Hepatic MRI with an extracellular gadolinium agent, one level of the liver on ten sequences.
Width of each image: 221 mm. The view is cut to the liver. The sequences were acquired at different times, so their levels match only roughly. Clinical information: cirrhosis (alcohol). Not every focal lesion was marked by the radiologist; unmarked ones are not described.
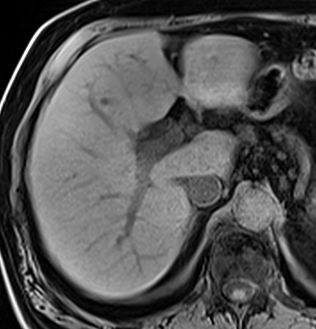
1. Pre-contrast T1 with fat suppression. A 62 mm mass in segments 2 and 3 is hypointense on pre-contrast T1.
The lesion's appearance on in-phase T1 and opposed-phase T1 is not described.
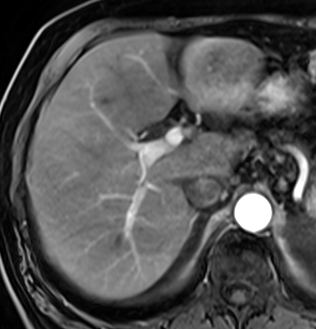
2. First of three arterial acquisitions.
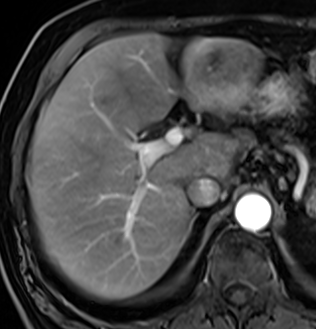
3. Arterial phase, second of three in one breath-hold. The mass is darker than the liver in the arterial phase.
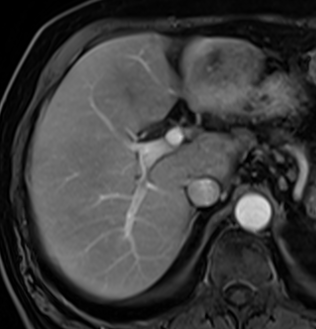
4. Third of three arterial acquisitions. The mass is darker than the liver in the arterial phase.
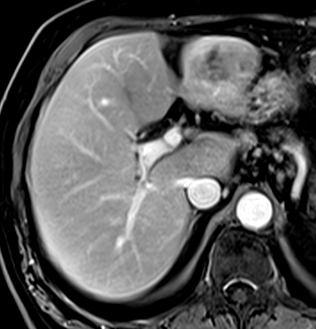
5. Portal venous phase T1 with fat suppression. The mass shows washout in the portal venous phase.
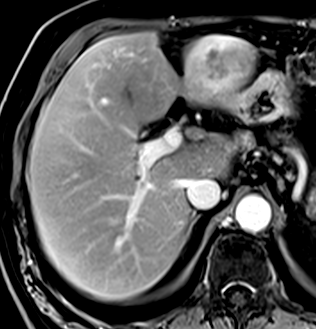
6. Delayed phase T1 with fat suppression. The mass has nearly the same signal as the liver in the delayed phase and has an enhancing capsule.
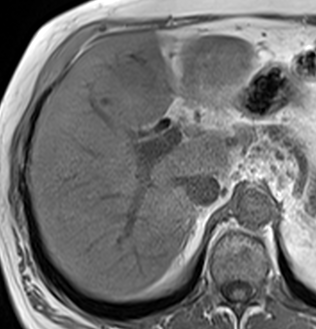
7. In-phase T1.
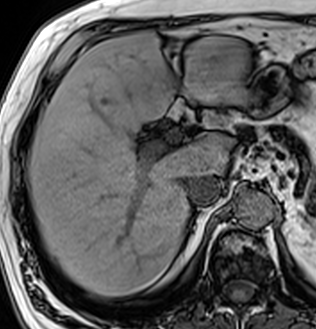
8. Opposed-phase T1.
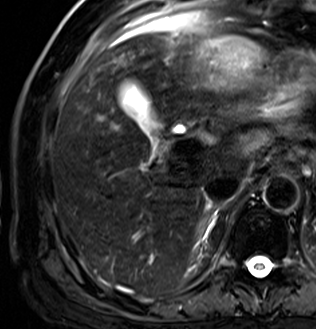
9. T2 with fat suppression. The mass is brighter than the liver on T2.
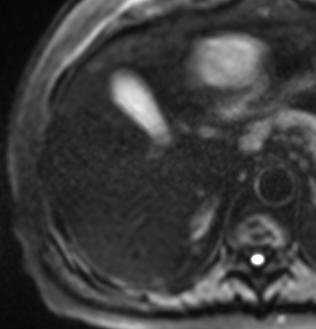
10. DWI at high b-value, b600. The mass is much brighter than the liver on high b-value diffusion.
FINDINGS: Arterial phase hyperenhancement was recorded for this lesion but is not obvious on these images.
IMPRESSION: Mass of 62 mm in segments 2 and 3. Major LI-RADS features recorded: arterial phase hyperenhancement, washout and an enhancing capsule. Also recorded: mosaic architecture and necrosis. LR-5, definitely HCC. Diagnosed as hepatocellular carcinoma on imaging.